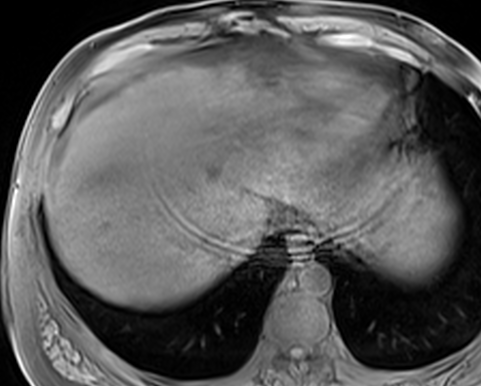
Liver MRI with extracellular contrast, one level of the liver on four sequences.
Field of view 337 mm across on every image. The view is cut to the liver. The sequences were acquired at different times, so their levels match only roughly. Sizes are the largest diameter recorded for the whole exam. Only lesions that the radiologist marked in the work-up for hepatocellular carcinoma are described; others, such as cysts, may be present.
Image 1: Pre-contrast T1 with fat suppression.
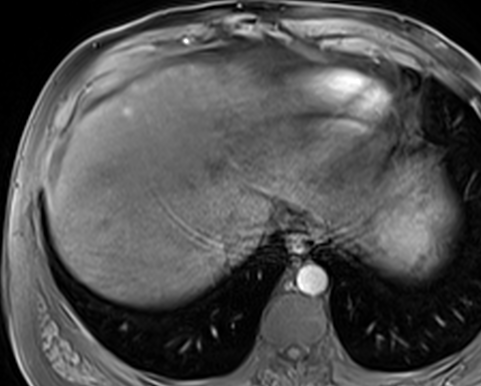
Image 2: Fat-suppressed T1, arterial phase.
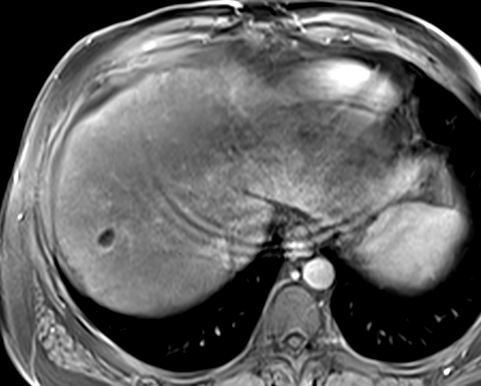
Image 3: Portal venous phase T1 with fat suppression.
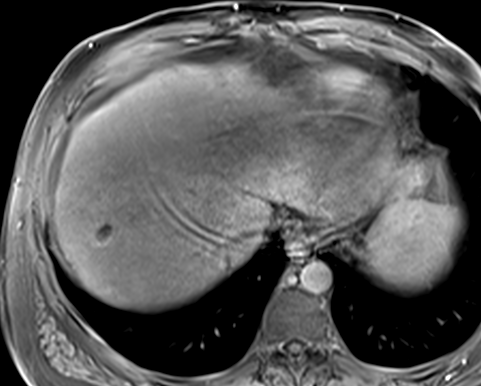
Image 4: T1 fat-sat after contrast, delayed phase.
Conclusion: No hepatocellular carcinoma was diagnosed in this patient. Known cirrhosis.